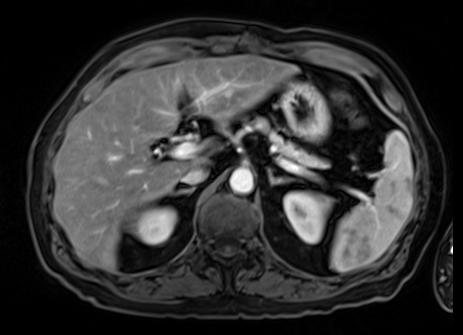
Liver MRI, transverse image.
Fat-suppressed T1, arterial phase.
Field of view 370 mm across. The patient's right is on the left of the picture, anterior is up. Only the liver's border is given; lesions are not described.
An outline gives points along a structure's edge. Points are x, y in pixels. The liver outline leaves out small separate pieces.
Liver outline: (186, 58) (281, 58) (287, 62) (300, 62) (302, 63) (302, 68) (291, 79) (276, 87) (260, 99) (255, 105) (246, 109) (231, 121) (218, 128) (210, 114) (205, 109) (197, 107) (190, 95) (186, 91) (184, 92) (181, 95) (179, 106) (173, 118) (161, 137) (155, 143) (154, 154) (160, 161) (201, 162) (204, 166) (202, 181) (194, 189) (179, 195) (157, 198) (140, 198) (128, 207) (123, 221) (123, 264) (122, 269) (119, 272) (114, 272) (100, 263) (81, 259) (66, 243) (66, 240) (55, 222) (54, 217) (55, 155) (60, 141) (60, 135) (65, 124) (77, 110) (114, 82) (134, 73).